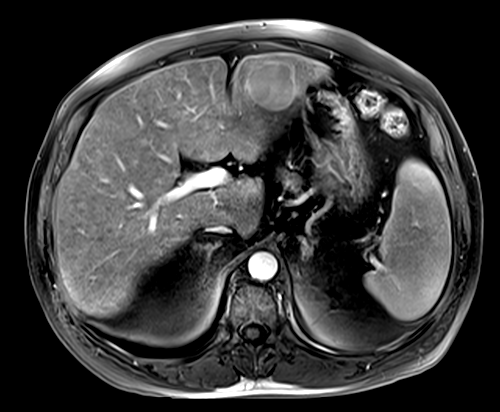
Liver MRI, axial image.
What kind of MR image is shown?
Portal venous phase T1 with fat suppression.
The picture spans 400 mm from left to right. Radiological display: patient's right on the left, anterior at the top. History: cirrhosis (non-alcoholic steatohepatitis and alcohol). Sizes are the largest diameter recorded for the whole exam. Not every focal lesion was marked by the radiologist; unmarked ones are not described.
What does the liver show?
42 mm segment III mass. It is brighter than the liver in the portal venous phase. The radiologist also recorded an enhancing capsule in the portal venous phase. Washout in the portal venous phase was recorded for this lesion but is not obvious on this image.
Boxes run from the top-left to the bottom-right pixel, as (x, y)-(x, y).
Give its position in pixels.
The mass lies within (248, 63)-(294, 109).
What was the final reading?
On the whole exam it was read as LR-5, definitely HCC. HCC by imaging criteria.